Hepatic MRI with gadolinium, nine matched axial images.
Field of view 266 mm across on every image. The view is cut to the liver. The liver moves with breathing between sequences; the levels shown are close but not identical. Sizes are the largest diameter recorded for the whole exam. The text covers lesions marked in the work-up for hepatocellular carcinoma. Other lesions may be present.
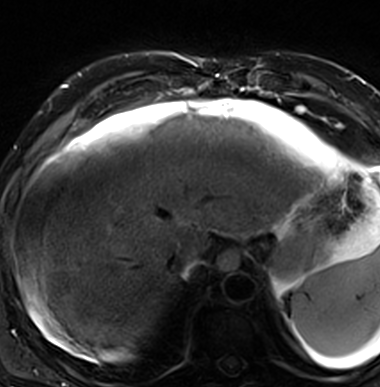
(1/9) Fat-suppressed T2. A 15 mm lesion in segment 7 is about isointense to the liver on T2.
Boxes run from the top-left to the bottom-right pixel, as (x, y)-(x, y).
Bounding box of the lesion: (112, 263)-(125, 276).
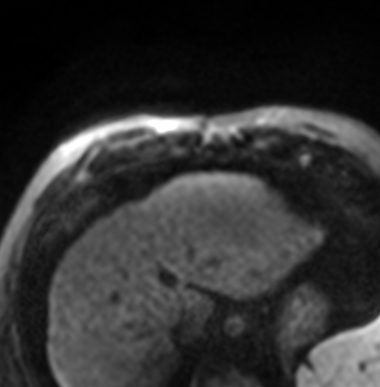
(2/9) Diffusion-weighted, high b-value (b = 800 s/mm²). The lesion has no correlate on high b-value diffusion.
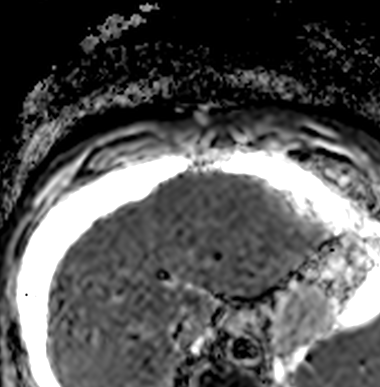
(3/9) Apparent diffusion coefficient map. The lesion is not visible on the ADC map.
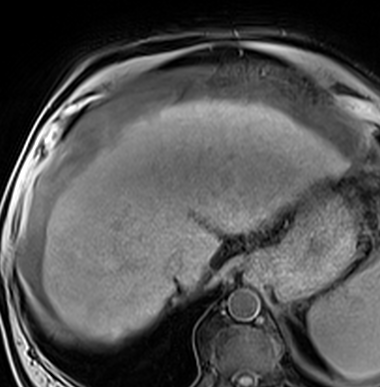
(4/9) Unenhanced T1 fat-sat. The lesion is about isointense to the liver on pre-contrast T1. The lesion lies within (107, 256)-(122, 272).
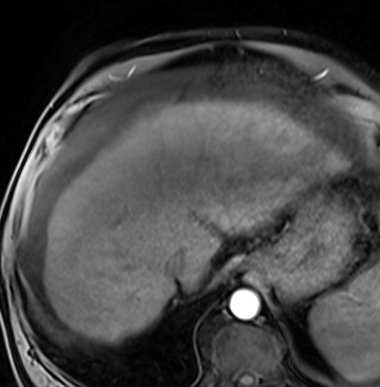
(5/9) First of three arterial acquisitions. The lesion has nearly the same signal as the liver in the arterial phase. Bounding box of the lesion: (108, 260)-(126, 277).
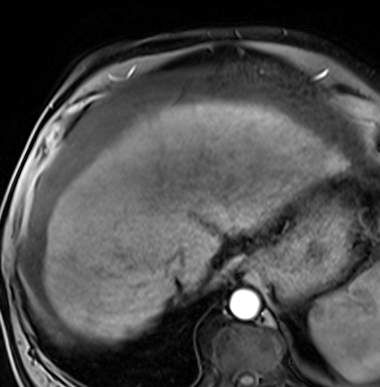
(6/9) Arterial phase, second of three in one breath-hold.
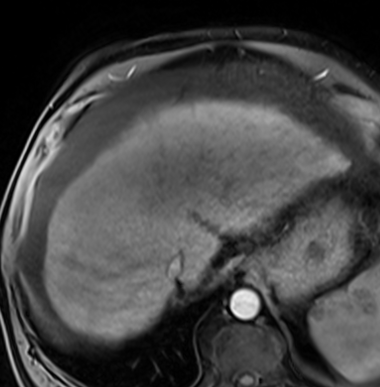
(7/9) Third of three arterial acquisitions.
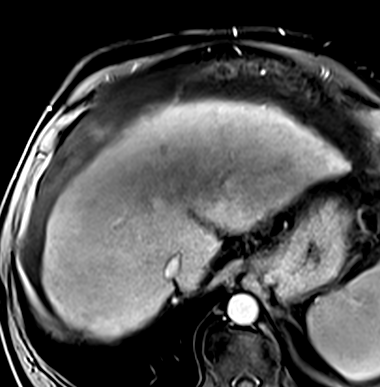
(8/9) Fat-suppressed T1, portal venous phase. The lesion has nearly the same signal as the liver in the portal venous phase. Position of the lesion: (105, 256)-(117, 268).
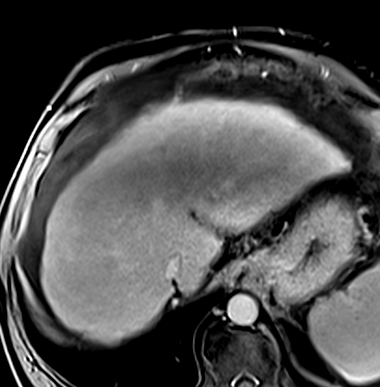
(9/9) T1 fat-sat after contrast, delayed phase. The lesion washes out in the delayed phase. Position of the lesion: (103, 255)-(115, 269).
Findings: The radiologist also recorded an enhancing capsule in the delayed phase. Arterial phase hyperenhancement was recorded for this lesion but is not obvious on these images. There is no restricted diffusion.
Conclusion: 15 mm segment 7 lesion. Major features: arterial phase hyperenhancement, washout and an enhancing capsule. LR-5, definitely HCC. Tissue diagnosis: moderately differentiated HCC.